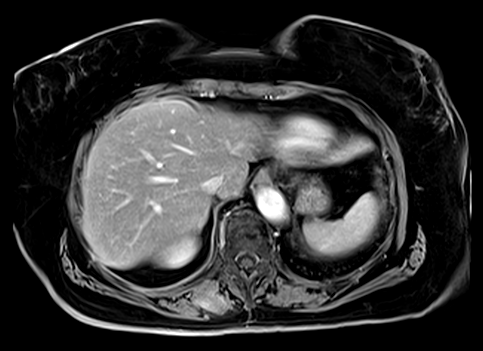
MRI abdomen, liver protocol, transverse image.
Fat-suppressed T1, delayed phase.
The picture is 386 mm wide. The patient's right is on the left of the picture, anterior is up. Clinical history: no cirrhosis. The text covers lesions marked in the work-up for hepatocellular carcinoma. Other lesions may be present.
This patient had no HCC.